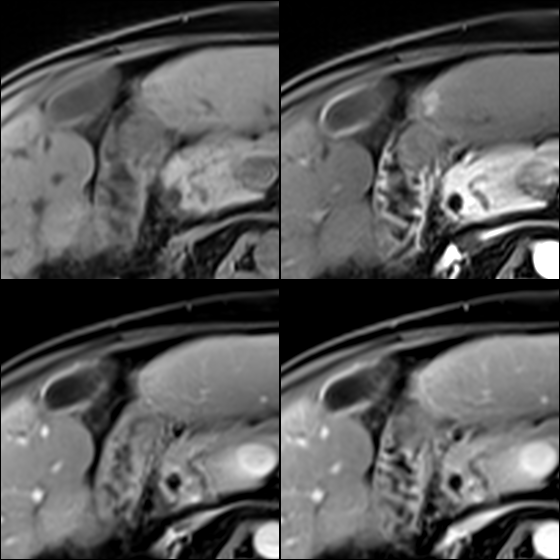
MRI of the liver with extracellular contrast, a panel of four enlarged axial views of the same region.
Tiles from left to right. Upper row: pre-contrast T1; arterial phase. Lower row: portal venous phase; delayed phase.
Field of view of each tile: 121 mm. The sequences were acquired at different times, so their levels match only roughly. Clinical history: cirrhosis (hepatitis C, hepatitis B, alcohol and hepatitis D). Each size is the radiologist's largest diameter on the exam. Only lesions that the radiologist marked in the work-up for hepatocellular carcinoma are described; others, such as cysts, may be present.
Findings: This image shows a 26 mm lesion in segment 3. It is darker than the liver on pre-contrast T1. It enhances slightly more than the liver in the arterial phase. It shows washout in the portal venous phase. It is darker than the liver in the delayed phase (washout). The radiologist also recorded an enhancing capsule. It is cut away from its widest part on these views.
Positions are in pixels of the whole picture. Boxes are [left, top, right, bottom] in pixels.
On the portal venous phase tile, the 26 mm lesion in segment 3 lies within [115, 401, 160, 447]. Position of the 26 mm lesion in segment 3 on the delayed phase tile: [395, 401, 440, 447].
Impression: Lesion of 26 mm in segment 3. Major LI-RADS features recorded: arterial phase hyperenhancement, washout and an enhancing capsule. LR-5 (definitely HCC). Biopsy showed poorly differentiated hepatocellular carcinoma. Another marked finding is a lesion of 12 mm in segment 3 (LR-4, presumed dysplastic nodule).